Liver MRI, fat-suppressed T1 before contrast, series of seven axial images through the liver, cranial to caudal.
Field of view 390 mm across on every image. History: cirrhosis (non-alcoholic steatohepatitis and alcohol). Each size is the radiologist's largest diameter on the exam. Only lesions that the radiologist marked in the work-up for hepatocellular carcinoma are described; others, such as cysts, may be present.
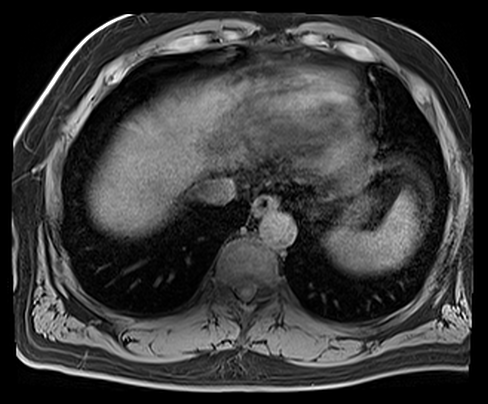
Image 1
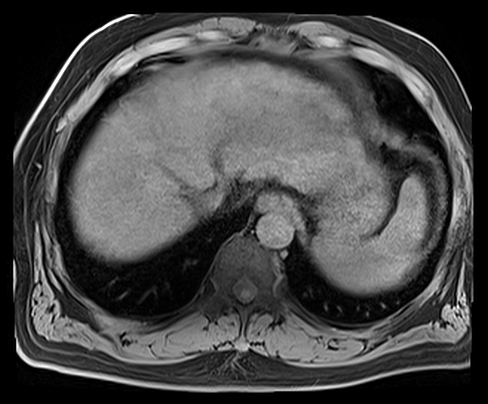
Image 2: A 15 mm observation in segment 8 is mildly hyperintense on pre-contrast T1.
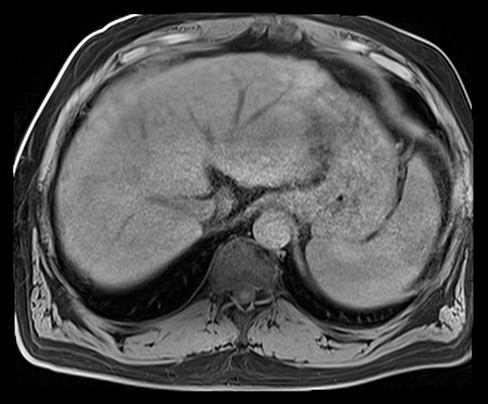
Image 3
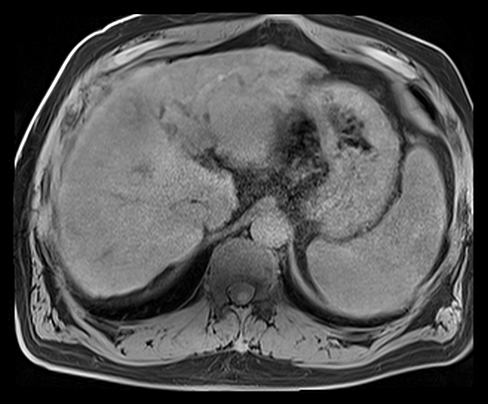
Image 4
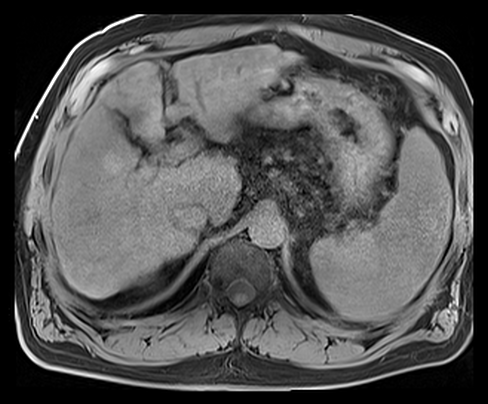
Image 5: An observation of 18 mm in segment 5 is hyperintense on pre-contrast T1.
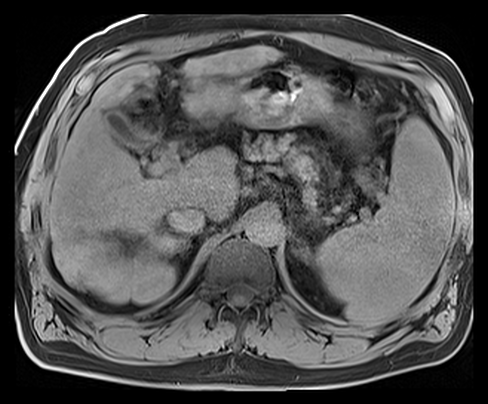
Image 6
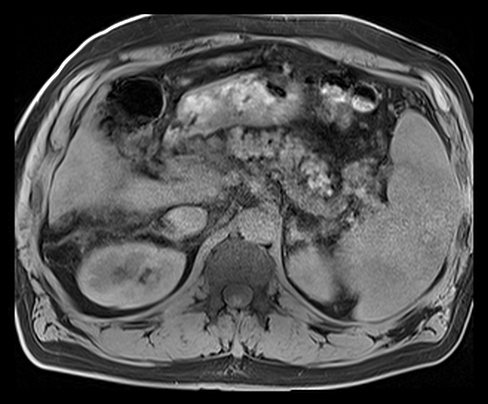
Image 7
Two lesions marked on this exam: observation of 18 mm in segment 5, LR-3, biopsy-proven HCC; 15 mm observation in segment 8, LR-3, presumed dysplastic nodule. Single tumor, early stage by the Barcelona criteria. The radiologist recorded moderate cirrhotic distortion.